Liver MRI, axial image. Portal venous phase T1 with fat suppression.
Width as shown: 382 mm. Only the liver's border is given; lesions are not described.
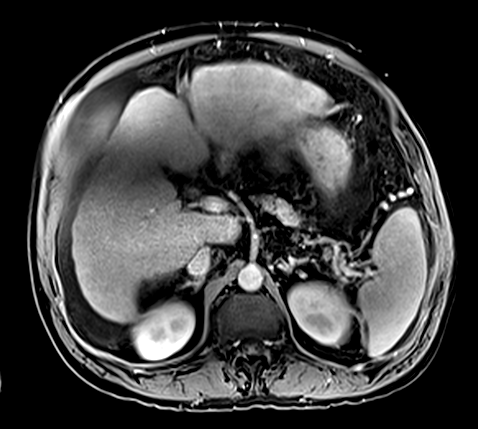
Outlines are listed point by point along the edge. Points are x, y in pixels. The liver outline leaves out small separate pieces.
The outline of the liver runs through 206,69 271,69 304,86 312,87 327,101 285,127 255,142 235,142 221,139 211,131 201,129 199,134 206,145 206,155 195,163 178,165 168,160 154,159 152,163 167,183 170,189 170,203 176,209 178,215 196,219 232,220 237,224 237,232 229,239 219,241 212,241 204,237 180,265 148,270 142,273 132,286 134,319 122,319 104,313 87,294 81,278 81,265 77,253 77,218 84,199 99,166 112,147 120,122 133,98 146,91 166,92 176,100 188,121 194,125 197,119 194,76 199,71.